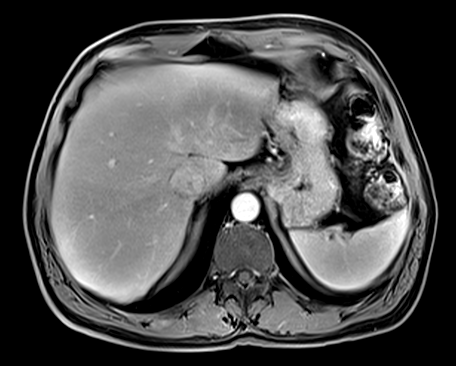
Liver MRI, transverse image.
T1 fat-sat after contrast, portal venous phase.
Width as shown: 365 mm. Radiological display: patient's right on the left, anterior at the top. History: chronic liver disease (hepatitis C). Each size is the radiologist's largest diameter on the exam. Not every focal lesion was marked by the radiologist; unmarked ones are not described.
- Impression: No HCC was found on this exam.
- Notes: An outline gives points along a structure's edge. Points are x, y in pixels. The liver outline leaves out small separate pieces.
The outline of the liver runs through (172, 65) (216, 65) (225, 68) (238, 69) (240, 71) (254, 72) (274, 80) (275, 84) (273, 93) (266, 111) (266, 118) (264, 120) (264, 126) (261, 131) (258, 144) (249, 153) (237, 158) (216, 156) (215, 160) (225, 169) (225, 171) (215, 184) (208, 186) (203, 172) (190, 166) (177, 166) (172, 171) (168, 178) (168, 187) (171, 195) (175, 199) (191, 205) (181, 231) (181, 239) (177, 251) (138, 297) (131, 301) (114, 300) (111, 297) (98, 293) (90, 288) (74, 275) (68, 266) (57, 239) (53, 227) (53, 215) (54, 205) (56, 203) (57, 184) (62, 170) (62, 163) (65, 157) (69, 138) (80, 115) (81, 108) (94, 86) (119, 72) (139, 68) (156, 68) (159, 66).